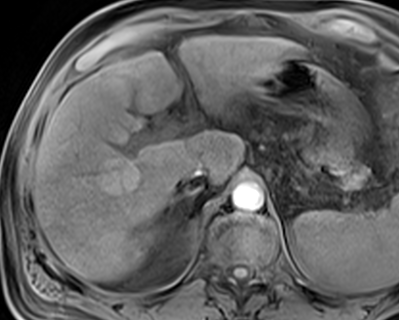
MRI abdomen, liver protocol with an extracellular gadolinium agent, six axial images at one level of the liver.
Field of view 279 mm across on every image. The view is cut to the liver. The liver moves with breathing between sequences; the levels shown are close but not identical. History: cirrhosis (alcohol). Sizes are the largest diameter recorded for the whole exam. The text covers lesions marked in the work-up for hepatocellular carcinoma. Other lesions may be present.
Image 1: Unenhanced T1 fat-sat. A 34 mm segment 5 mass is hyperintense on pre-contrast T1.
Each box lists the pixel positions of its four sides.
Bounding box of the mass: left=101, top=158, right=138, bottom=194.
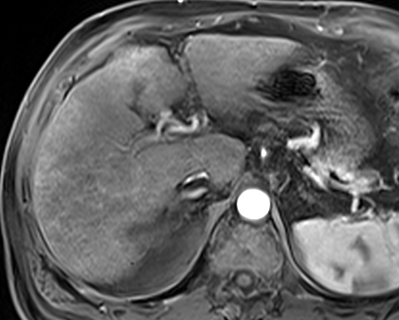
Image 2: Fat-suppressed T1, arterial phase. The mass has nearly the same signal as the liver in the arterial phase. Position of the mass: left=97, top=157, right=140, bottom=194.
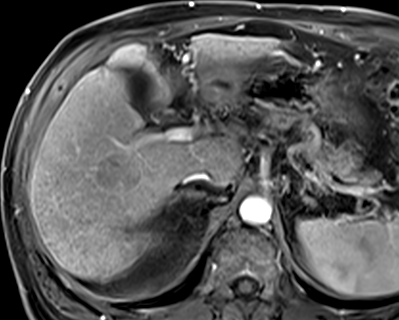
Image 3: Fat-suppressed T1, portal venous phase. The mass washes out in the portal venous phase. The mass lies within left=97, top=152, right=140, bottom=192.
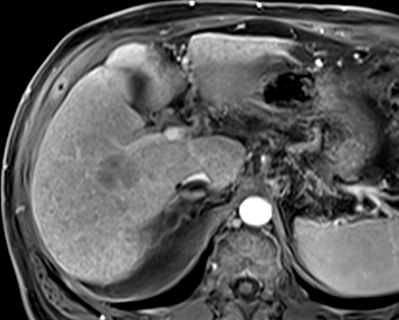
Image 4: Fat-suppressed T1, delayed phase. The mass washes out in the delayed phase. Position of the mass: left=95, top=152, right=140, bottom=190.
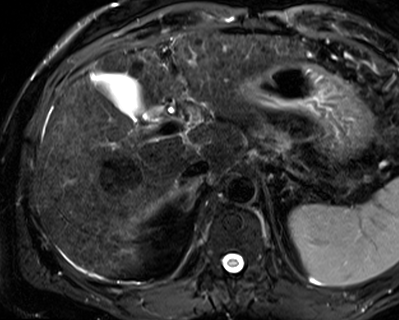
Image 5: T2 fat-sat. The mass has low signal on T2. The mass lies within left=99, top=157, right=141, bottom=194.
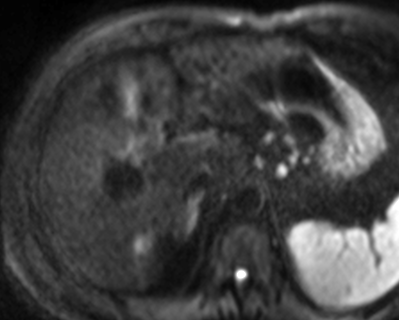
Image 6: Diffusion-weighted, high b-value, b600. The mass can be seen on high b-value diffusion. The mass lies within left=100, top=159, right=140, bottom=195.
Reading: An enhancing capsule was recorded for this lesion. Arterial phase hyperenhancement was recorded for this lesion but is not obvious on these images.
Conclusion: 34 mm mass in segment 5. Also recorded: nodule-in-nodule architecture and fat in the lesion. LR-5, definitely HCC. Biopsy showed well differentiated hepatocellular carcinoma.